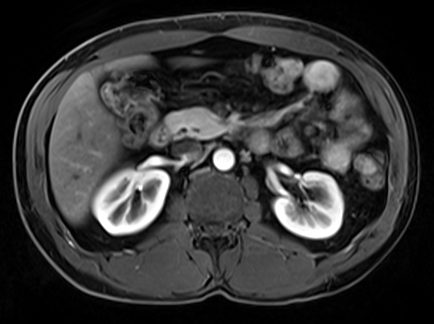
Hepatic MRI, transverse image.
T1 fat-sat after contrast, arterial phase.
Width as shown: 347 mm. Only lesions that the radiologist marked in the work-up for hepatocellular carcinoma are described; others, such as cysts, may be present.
No hepatocellular carcinoma was diagnosed in this patient. No cirrhosis was recorded.
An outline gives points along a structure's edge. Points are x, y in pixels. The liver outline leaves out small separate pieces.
The liver's border passes through (137, 56) (148, 56) (156, 65) (133, 67) (125, 70) (119, 68) (106, 70) (102, 78) (93, 87) (95, 96) (111, 117) (113, 127) (119, 140) (119, 153) (108, 172) (87, 196) (84, 216) (81, 222) (76, 224) (68, 217) (57, 202) (52, 183) (51, 154) (56, 125) (61, 113) (61, 108) (74, 85) (87, 72) (117, 60) (134, 58). A separate part of the liver in this plane: (175, 58) (217, 61) (211, 61) (189, 67) (173, 68) (172, 64) (166, 61) (168, 59).